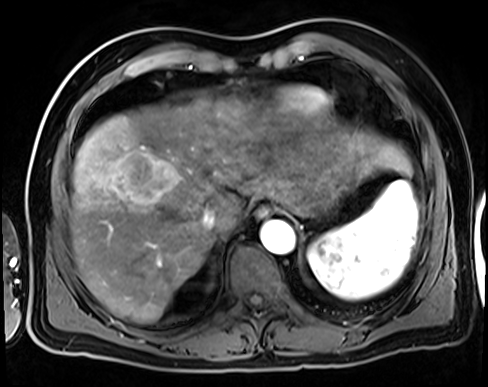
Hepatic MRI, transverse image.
Fat-suppressed T1, arterial phase.
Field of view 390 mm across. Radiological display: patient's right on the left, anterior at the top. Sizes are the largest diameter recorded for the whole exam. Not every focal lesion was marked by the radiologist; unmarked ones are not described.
Reading: A 70 mm segment 8 lesion is seen. It is hyperenhancing in the arterial phase.
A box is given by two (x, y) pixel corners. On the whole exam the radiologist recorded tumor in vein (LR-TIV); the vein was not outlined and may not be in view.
Bounding box of the lesion: (107, 154)-(179, 204).
IMPRESSION: Recorded diagnosis: HCC.